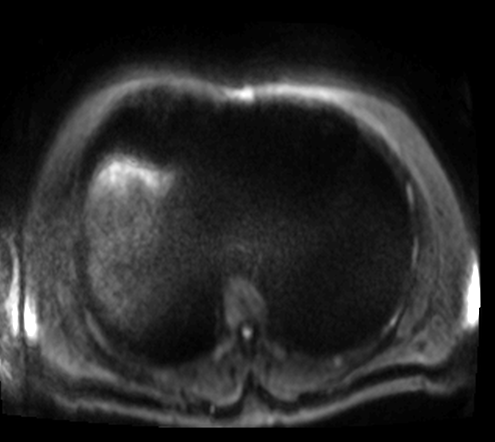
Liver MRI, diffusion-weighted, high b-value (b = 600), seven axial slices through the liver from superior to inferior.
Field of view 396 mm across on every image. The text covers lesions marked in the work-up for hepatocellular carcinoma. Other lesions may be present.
1.
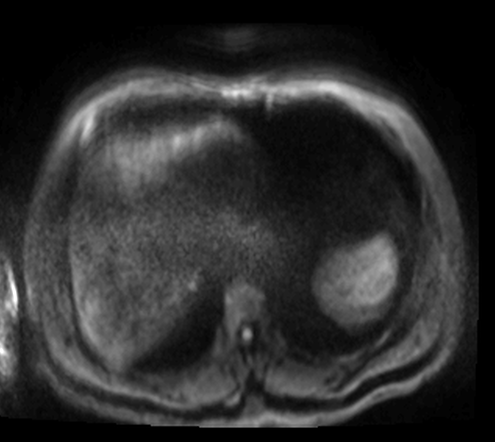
2.
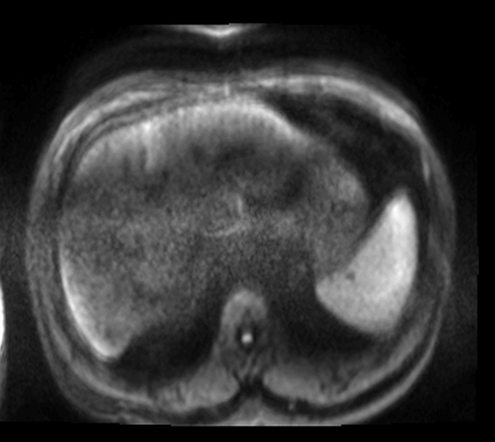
3.
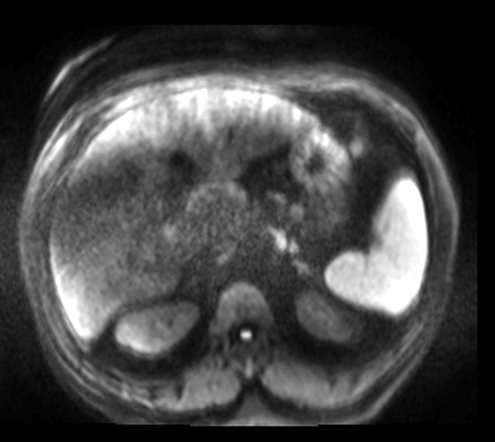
4.
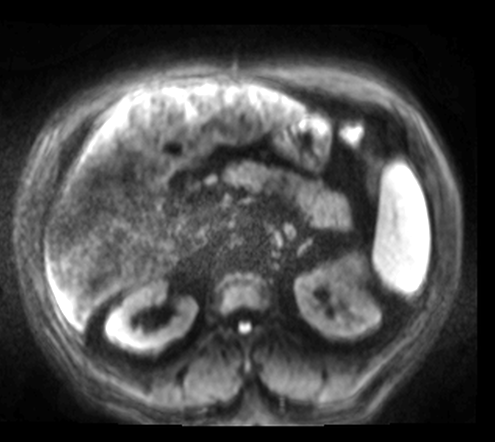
5.
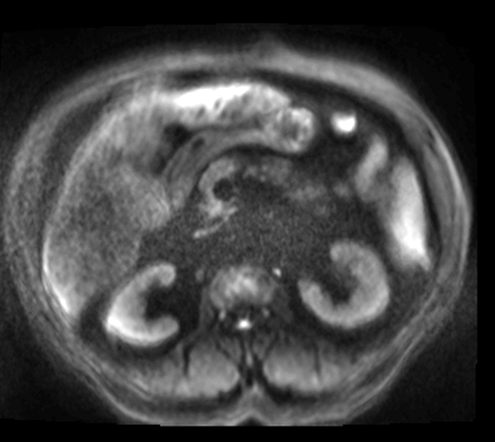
6.
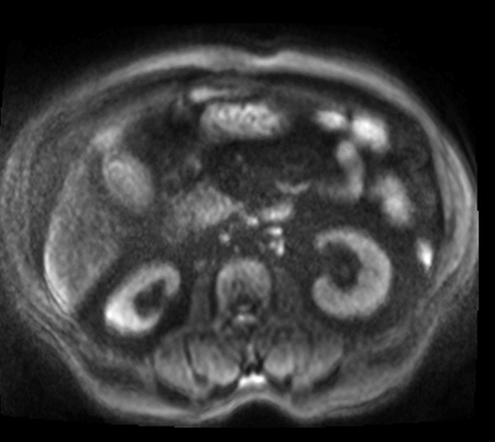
7.
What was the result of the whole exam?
This patient had no HCC. Known cirrhosis.